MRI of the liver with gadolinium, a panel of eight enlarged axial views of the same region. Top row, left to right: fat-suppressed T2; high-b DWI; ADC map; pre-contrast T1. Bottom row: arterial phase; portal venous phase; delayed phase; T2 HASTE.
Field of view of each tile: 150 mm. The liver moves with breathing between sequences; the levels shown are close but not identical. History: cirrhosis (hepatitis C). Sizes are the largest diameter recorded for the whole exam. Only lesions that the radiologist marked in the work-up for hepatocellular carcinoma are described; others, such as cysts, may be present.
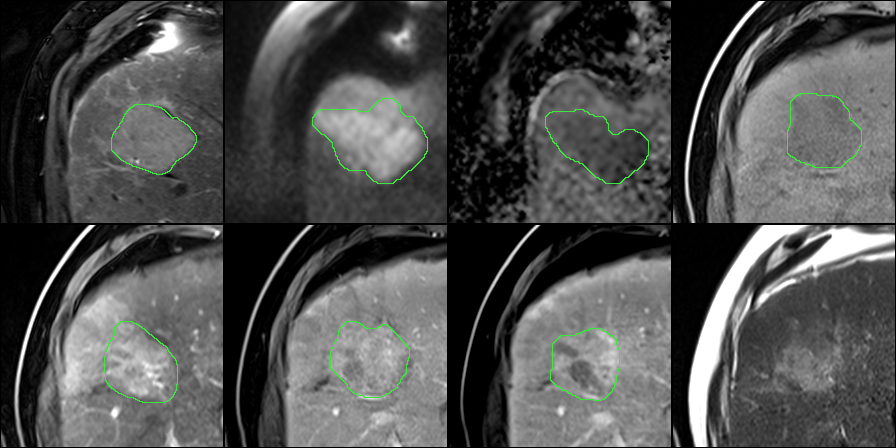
Findings: An observation of 70 mm in segment VIII is seen. It is mildly hyperintense on T2. It has high signal on high b-value diffusion. It has a lower ADC than the liver. It is hypointense on pre-contrast T1. It is hyperenhancing in the arterial phase. It has nearly the same signal as the liver in the portal venous phase. It shows washout in the delayed phase and has an enhancing capsule. It restricts diffusion: bright at high b-value and dark on the ADC map.
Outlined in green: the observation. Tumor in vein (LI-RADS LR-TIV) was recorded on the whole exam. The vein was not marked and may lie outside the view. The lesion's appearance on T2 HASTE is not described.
Impression: 70 mm observation in segment VIII. Also recorded: mosaic architecture, blood products in the lesion and necrosis. Recorded as hepatocellular carcinoma.